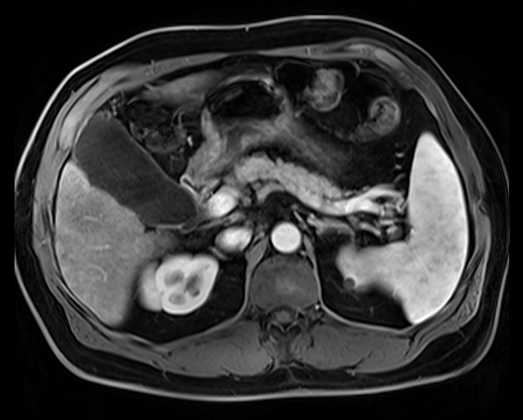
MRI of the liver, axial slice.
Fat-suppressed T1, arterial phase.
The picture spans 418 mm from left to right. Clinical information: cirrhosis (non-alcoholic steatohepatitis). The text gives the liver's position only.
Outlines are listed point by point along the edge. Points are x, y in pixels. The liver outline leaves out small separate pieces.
Liver outline: (74, 161) (84, 180) (91, 189) (107, 197) (116, 206) (133, 213) (142, 222) (143, 225) (141, 233) (149, 245) (148, 252) (140, 259) (136, 260) (129, 269) (122, 297) (122, 311) (118, 320) (113, 320) (106, 316) (81, 293) (68, 273) (63, 261) (59, 238) (60, 188) (65, 169). Another part of it: (204, 75) (204, 88) (206, 93) (202, 99) (202, 104) (200, 105) (196, 99) (169, 98) (160, 93) (160, 90) (164, 85) (199, 78).